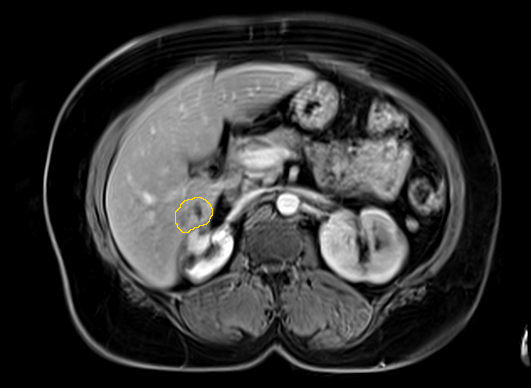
MRI of the liver, axial slice.
Delayed phase T1 with fat suppression.
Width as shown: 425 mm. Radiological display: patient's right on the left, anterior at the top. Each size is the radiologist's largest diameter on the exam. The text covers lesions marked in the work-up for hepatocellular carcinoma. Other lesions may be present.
FINDINGS: Lesion of 3.0 cm in segment 7. It washes out in the delayed phase.
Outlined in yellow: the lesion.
Impression: Reading of the full exam: LI-RADS LR-5. Biopsy showed well differentiated hepatocellular carcinoma.